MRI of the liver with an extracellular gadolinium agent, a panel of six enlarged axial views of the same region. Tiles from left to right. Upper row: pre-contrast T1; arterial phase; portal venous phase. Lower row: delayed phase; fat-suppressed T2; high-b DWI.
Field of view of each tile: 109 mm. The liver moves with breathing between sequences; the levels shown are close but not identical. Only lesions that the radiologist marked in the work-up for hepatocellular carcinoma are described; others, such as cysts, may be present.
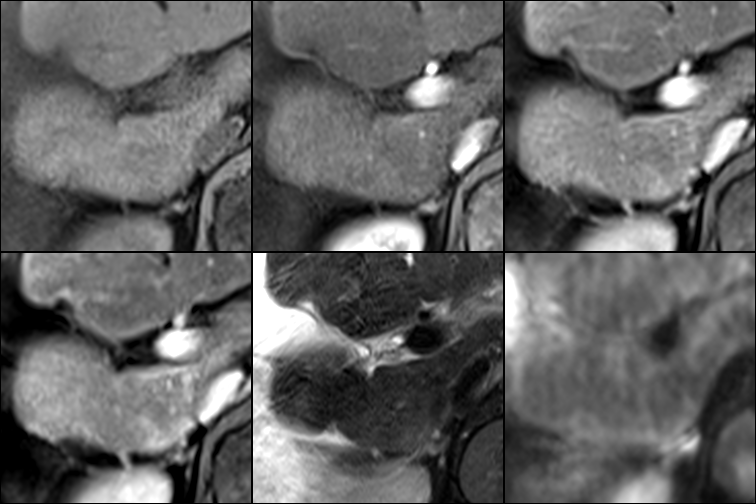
{"impression": "No hepatocellular carcinoma was diagnosed in this patient. Background: cirrhosis."}